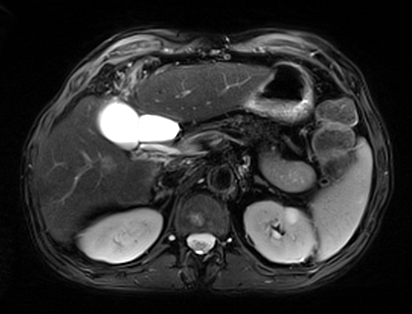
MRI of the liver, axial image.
T2 with fat suppression.
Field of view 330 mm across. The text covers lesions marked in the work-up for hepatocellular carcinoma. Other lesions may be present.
FINDINGS: There is a 15 mm segment 5 lesion. It is hyperintense on T2.
Impression: With all sequences, the radiologist's category is LI-RADS category LR-4 (probably HCC). Tissue diagnosis: moderately differentiated HCC.